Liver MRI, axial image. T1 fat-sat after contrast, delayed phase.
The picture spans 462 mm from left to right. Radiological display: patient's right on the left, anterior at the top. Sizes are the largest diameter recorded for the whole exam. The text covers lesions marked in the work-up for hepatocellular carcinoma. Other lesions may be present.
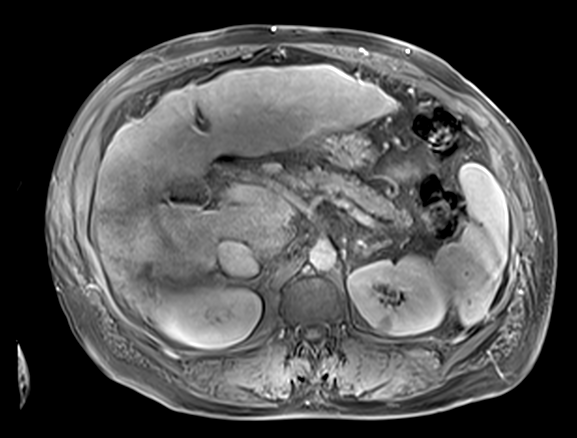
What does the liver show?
No hepatocellular carcinoma was diagnosed in this patient. Background: cirrhosis.